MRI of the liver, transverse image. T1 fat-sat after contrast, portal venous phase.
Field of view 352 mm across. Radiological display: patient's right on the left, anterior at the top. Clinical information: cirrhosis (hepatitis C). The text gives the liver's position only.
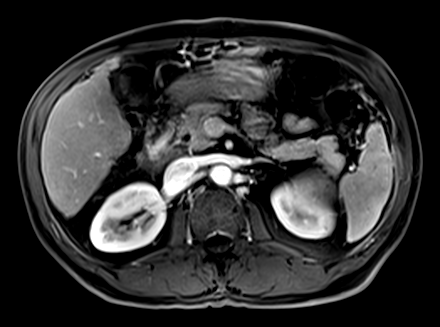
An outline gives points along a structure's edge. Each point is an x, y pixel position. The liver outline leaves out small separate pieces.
The outline of the liver runs through 103,67 110,73 110,81 117,100 127,111 128,116 132,120 133,129 135,131 135,141 130,150 118,161 108,177 100,183 90,196 88,202 75,215 65,215 50,201 49,195 45,191 44,169 42,166 42,119 61,89 68,85 81,82 86,79 88,75.